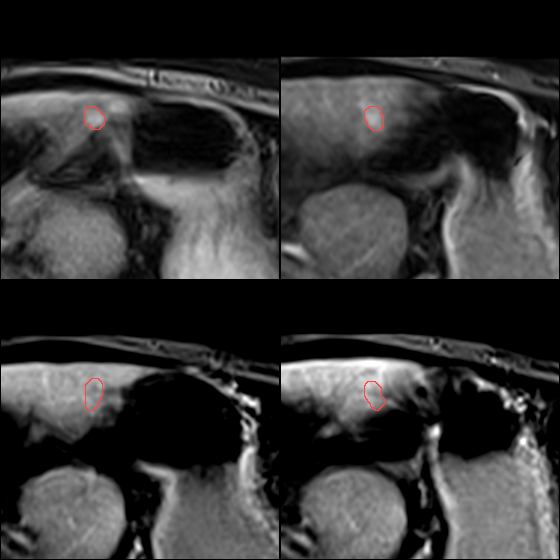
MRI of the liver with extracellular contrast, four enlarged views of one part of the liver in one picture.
Tiles from left to right. Upper row: pre-contrast T1; arterial phase. Lower row: portal venous phase; delayed phase.
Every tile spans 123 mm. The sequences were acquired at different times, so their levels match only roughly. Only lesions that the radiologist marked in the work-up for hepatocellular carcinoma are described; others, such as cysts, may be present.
This image shows a 12 mm segment III lesion. It is visible on pre-contrast T1. It is hyperenhancing in the arterial phase. It is darker than the liver in the portal venous phase (washout) and shows no capsule. It washes out in the delayed phase.
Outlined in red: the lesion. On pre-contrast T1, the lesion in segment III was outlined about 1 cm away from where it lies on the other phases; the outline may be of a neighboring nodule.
LI-RADS LR-5. HCC by imaging criteria.